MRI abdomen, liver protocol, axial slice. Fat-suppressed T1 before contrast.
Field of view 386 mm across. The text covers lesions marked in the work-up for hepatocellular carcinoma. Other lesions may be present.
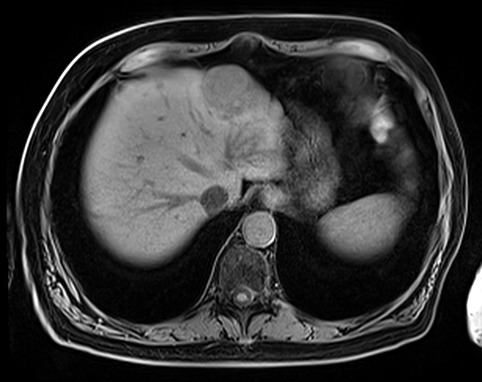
- Findings: A 62 mm lesion in segments 2 and 3 is seen. It is hypointense on pre-contrast T1. It is cut away from its widest part here.
- Impression: On the whole exam it was read as LR-5 (definitely HCC). Diagnosed as hepatocellular carcinoma on imaging.